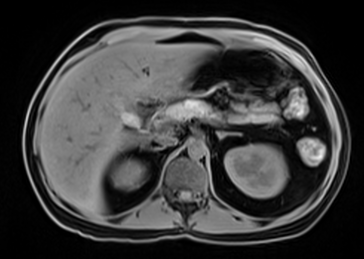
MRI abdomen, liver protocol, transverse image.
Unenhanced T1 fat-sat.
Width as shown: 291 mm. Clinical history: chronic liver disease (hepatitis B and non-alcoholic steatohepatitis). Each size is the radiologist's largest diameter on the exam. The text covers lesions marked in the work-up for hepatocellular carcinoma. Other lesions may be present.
- Impression: No hepatocellular carcinoma was diagnosed in this patient.